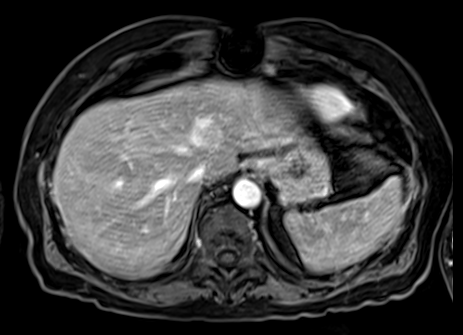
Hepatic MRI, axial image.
Fat-suppressed T1, delayed phase.
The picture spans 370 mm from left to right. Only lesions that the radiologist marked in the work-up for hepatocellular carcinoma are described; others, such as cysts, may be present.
An observation in segments 2 and 4 is seen. It is brighter than the liver in the delayed phase. The radiologist also recorded an enhancing capsule in the delayed phase. Washout in the delayed phase was recorded for this lesion but is not obvious on this image.
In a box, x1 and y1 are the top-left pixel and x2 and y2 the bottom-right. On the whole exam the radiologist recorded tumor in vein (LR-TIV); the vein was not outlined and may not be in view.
Position of the observation: x1=185 y1=118 x2=223 y2=153. Biopsy: well differentiated hepatocellular carcinoma.